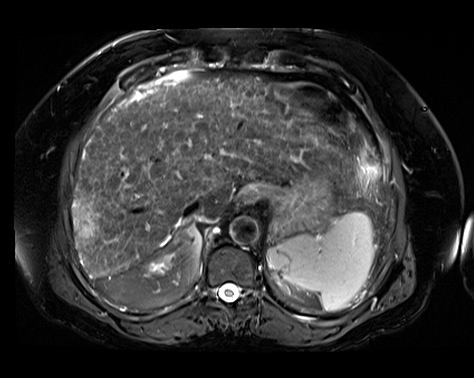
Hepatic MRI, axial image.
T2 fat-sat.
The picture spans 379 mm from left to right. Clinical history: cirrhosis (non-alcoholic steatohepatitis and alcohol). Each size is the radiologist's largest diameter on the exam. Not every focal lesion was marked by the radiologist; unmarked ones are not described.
Findings: A lesion of 63 mm in segments 5, 6, 7 and 8 is seen. It is brighter than the liver on T2. This slice passes off its center.
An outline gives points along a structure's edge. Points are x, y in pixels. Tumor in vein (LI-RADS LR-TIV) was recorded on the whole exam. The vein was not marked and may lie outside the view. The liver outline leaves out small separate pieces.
Outline of the lesion: 81,197 91,200 92,210 100,217 97,232 99,237 91,245 80,243 75,235 72,210 74,203.
Summary: Biopsy: hepatocellular carcinoma.
The liver's border passes through 177,80 225,80 228,82 263,86 290,94 295,98 298,104 307,109 340,138 347,150 360,183 361,194 359,196 354,196 346,193 329,179 312,177 306,171 302,171 294,177 287,177 281,182 269,179 245,180 240,177 230,175 228,177 228,182 231,190 227,200 215,215 210,217 206,213 205,207 200,198 197,197 192,199 186,202 178,210 177,216 172,224 158,236 154,243 128,260 92,275 80,254 75,231 74,210 74,189 78,183 78,174 89,144 113,114 121,107 135,98 147,93 151,89 161,85 173,84.